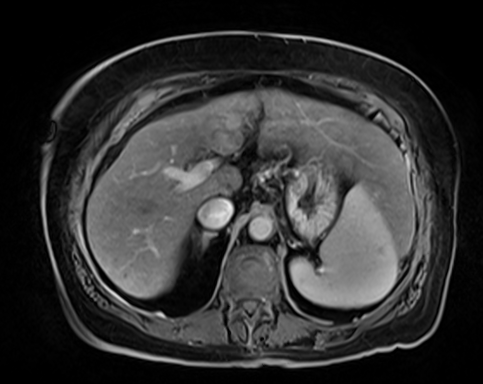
Hepatic MRI, transverse image.
Fat-suppressed T1, arterial phase.
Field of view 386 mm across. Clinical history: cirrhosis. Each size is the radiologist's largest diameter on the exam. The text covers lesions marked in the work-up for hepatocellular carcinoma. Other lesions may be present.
There is a 44 mm segment 4 mass. It enhances more than the liver in the arterial phase.